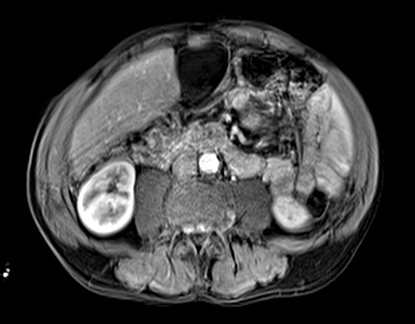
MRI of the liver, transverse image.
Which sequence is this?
T1 fat-sat after contrast, portal venous phase.
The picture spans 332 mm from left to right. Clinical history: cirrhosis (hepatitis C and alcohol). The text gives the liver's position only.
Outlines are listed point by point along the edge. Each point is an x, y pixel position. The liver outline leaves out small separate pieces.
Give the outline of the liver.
The outline of the liver runs through 169,48 172,49 172,81 175,84 177,93 172,98 162,102 130,131 108,144 97,154 95,159 80,172 79,175 76,175 72,165 74,160 74,142 84,114 101,97 108,84 120,71 141,59.